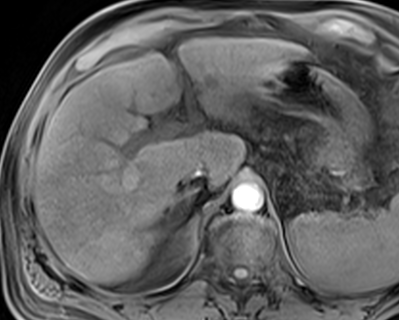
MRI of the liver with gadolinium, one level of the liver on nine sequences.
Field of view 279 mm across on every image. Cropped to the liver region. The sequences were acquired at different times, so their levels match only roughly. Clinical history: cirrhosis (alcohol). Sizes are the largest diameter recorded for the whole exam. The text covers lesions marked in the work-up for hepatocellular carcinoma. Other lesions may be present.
(1/9) Fat-suppressed T1 before contrast. A 3.4 cm segment V observation is mildly hyperintense on pre-contrast T1.
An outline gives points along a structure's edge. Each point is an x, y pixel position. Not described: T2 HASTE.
The outline of the observation runs through 111,158 122,158 130,162 138,170 136,186 123,194 112,194 107,192 103,186 104,166.
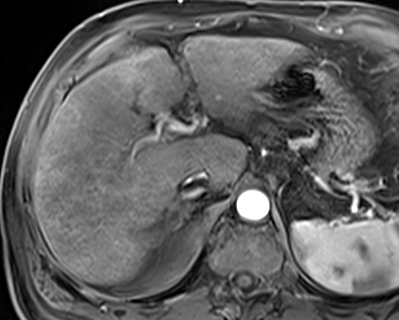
(2/9) Arterial phase T1 with fat suppression. The observation is about isointense to the liver in the arterial phase. Outline of the observation: 109,157 126,157 140,167 140,181 135,192 129,194 115,194 106,191 99,186 97,182 99,165.
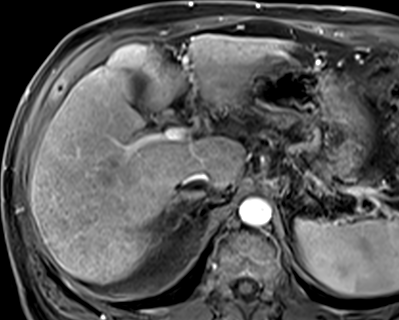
(3/9) Portal venous phase T1 with fat suppression. The observation washes out in the portal venous phase. Outline of the observation: 109,154 124,154 136,158 140,166 142,181 129,190 112,190 109,188 103,188 95,180 95,166 101,156 107,156.
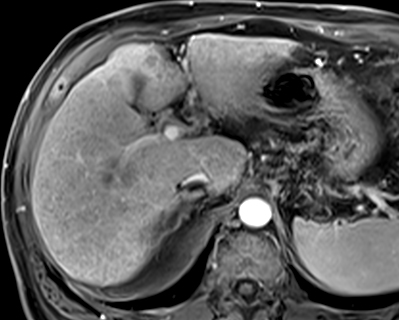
(4/9) T1 fat-sat after contrast, delayed phase. The observation is darker than the liver in the delayed phase (washout). The outline of the observation runs through 114,156 120,156 134,162 138,170 136,172 136,182 131,186 126,188 115,188 103,184 99,178 99,166 107,158 113,158.
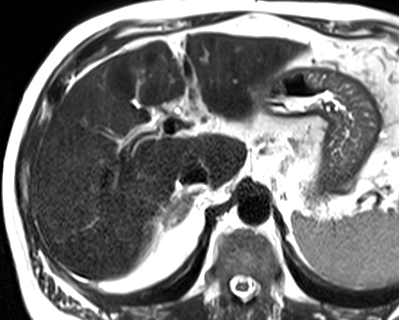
(5/9) T2 HASTE.
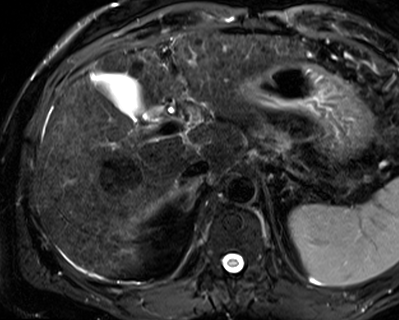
(6/9) T2 fat-sat. The observation is hypointense on T2. The outline of the observation runs through 119,157 129,157 136,161 141,171 141,179 137,188 128,189 123,194 110,194 103,189 99,176 106,159.
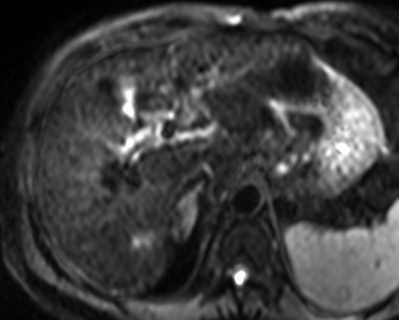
(7/9) DWI at low b-value (b = 50 s/mm²). Outline of the observation: 125,159 128,159 139,172 140,181 137,187 126,195 117,195 115,193 102,191 100,187 100,166 110,160 117,164 122,164.
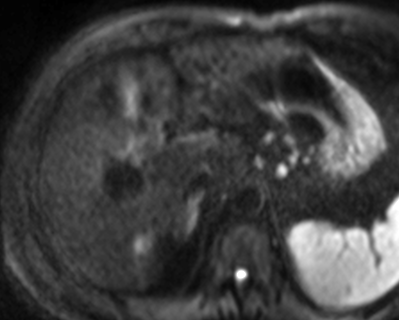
(8/9) DWI at high b-value, b600. The observation is visible on high b-value diffusion. The outline of the observation runs through 125,159 128,159 139,172 140,181 137,187 126,195 117,195 115,193 102,191 100,187 100,166 110,160 117,164 122,164.
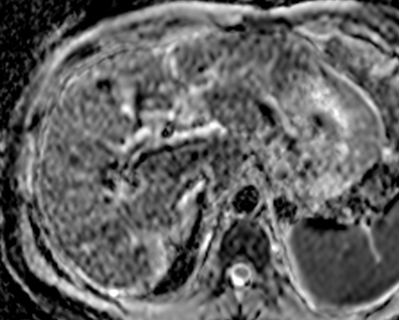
(9/9) ADC map. The observation is visible on the ADC map. The outline of the observation runs through 113,162 131,166 135,171 139,183 133,193 113,193 104,186 102,182 104,170 109,168.
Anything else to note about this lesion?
An enhancing capsule was recorded for this lesion. Arterial phase hyperenhancement was recorded for this lesion but is not obvious on these images.
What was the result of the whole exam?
3.4 cm segment V observation. Major LI-RADS features recorded: arterial phase hyperenhancement, washout and an enhancing capsule. Further features on the exam: nodule-in-nodule architecture and fat in the lesion. LI-RADS LR-5. Tissue diagnosis: well differentiated HCC.